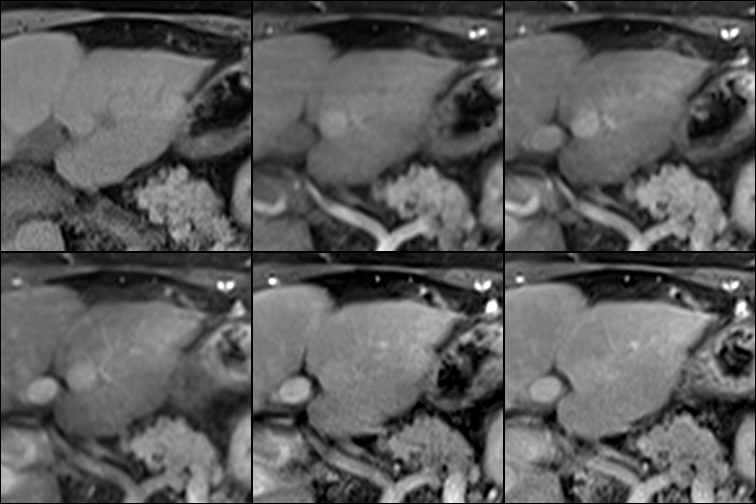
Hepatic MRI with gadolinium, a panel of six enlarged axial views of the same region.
Top row, left to right: pre-contrast T1; first of three arterial acquisitions; arterial phase, second of three in one breath-hold. Bottom row: third of three arterial acquisitions; portal venous phase; delayed phase.
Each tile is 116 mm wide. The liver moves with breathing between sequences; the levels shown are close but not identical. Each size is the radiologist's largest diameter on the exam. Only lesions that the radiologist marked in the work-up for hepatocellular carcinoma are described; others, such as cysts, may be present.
- Findings: This image shows a lesion of 16 mm in segment III. It is about isointense to the liver on pre-contrast T1. It enhances more than the liver in the arterial phase. It does not wash out in the portal venous phase and has no enhancing capsule. It shows no washout in the delayed phase.
- Impression: 16 mm lesion in segment III. LI-RADS category LR-4 (probably HCC). The major features alone give LR-3; ancillary features allow a step up to LR-4. Biopsy: moderately differentiated hepatocellular carcinoma.